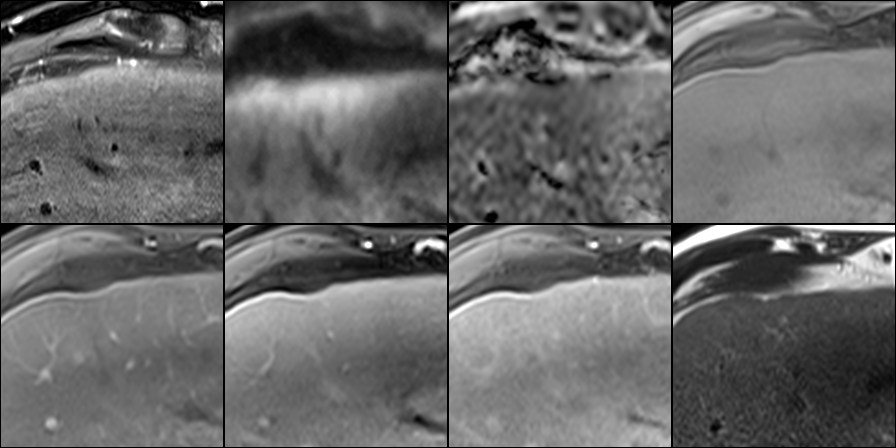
MRI of the liver with an extracellular gadolinium agent, eight enlarged views of one part of the liver in one picture.
Tiles from left to right. Upper row: fat-suppressed T2; high-b DWI; ADC map; pre-contrast T1. Lower row: arterial phase; portal venous phase; delayed phase; T2 HASTE.
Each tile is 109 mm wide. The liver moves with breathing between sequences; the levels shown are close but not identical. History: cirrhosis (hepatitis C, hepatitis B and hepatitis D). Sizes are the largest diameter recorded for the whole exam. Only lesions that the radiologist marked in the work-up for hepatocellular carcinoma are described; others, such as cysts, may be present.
Findings: A 12 mm nodule in segment IV is seen. It enhances more than the liver in the arterial phase. It shows subtle washout in the portal venous phase. It is darker than the liver in the delayed phase (washout). It has no correlate on T2, on high b-value diffusion, on the ADC map or on pre-contrast T1. An enhancing capsule was recorded for this lesion. No restricted diffusion is seen.
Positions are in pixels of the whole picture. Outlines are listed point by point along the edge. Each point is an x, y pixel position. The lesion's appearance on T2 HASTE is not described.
On the arterial phase tile, the outline of the nodule runs through 77,351 83,351 89,357 89,366 83,366 74,360.
IMPRESSION: Nodule of 12 mm in segment IV. Major features: arterial phase hyperenhancement, washout and an enhancing capsule. LR-5, definitely HCC. HCC by imaging criteria.